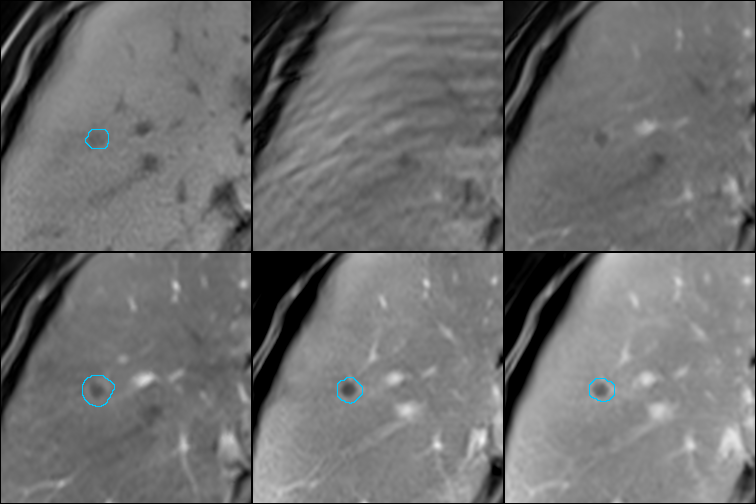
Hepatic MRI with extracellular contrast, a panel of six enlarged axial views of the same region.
Tiles from left to right. Upper row: pre-contrast T1; arterial phase, first of three in one breath-hold; second of three arterial acquisitions. Lower row: arterial phase, third of three in one breath-hold; portal venous phase; delayed phase.
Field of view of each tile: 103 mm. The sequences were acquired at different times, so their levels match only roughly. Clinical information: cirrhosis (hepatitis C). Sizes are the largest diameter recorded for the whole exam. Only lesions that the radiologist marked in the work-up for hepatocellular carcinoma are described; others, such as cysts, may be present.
This image shows a lesion of 12 mm in segment 8. It has low signal on pre-contrast T1. It enhances at its periphery in the arterial phase. It is darker than the liver in the portal venous phase. It is darker than the liver in the delayed phase. The radiologist also recorded an enhancing capsule.
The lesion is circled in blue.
Major LI-RADS features recorded: an enhancing capsule. Also recorded: fat in the lesion. LR-4, probably HCC. The major features alone give LR-3; ancillary features allow a step up to LR-4. Biopsy: moderately differentiated hepatocellular carcinoma.